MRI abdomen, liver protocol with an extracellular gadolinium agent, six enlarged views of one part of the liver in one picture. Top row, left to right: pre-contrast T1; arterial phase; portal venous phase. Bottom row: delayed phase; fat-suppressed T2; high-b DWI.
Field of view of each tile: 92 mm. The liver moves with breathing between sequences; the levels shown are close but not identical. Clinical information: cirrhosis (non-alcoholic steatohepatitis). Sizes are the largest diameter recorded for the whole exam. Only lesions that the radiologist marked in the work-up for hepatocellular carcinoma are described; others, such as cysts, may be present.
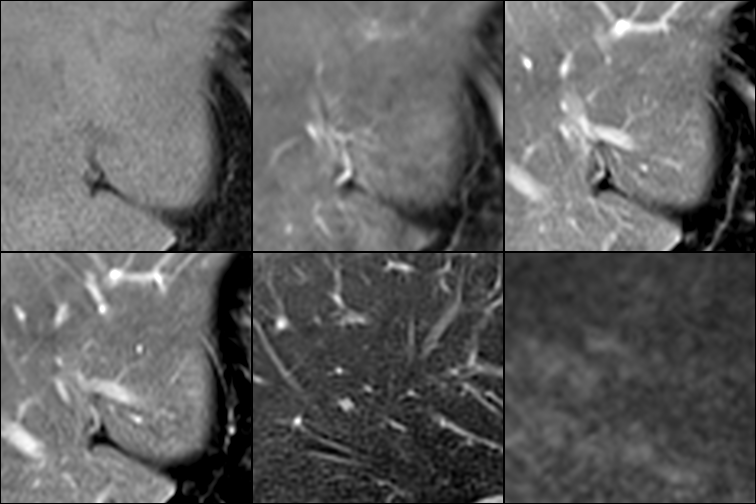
IMPRESSION: This patient had no HCC.